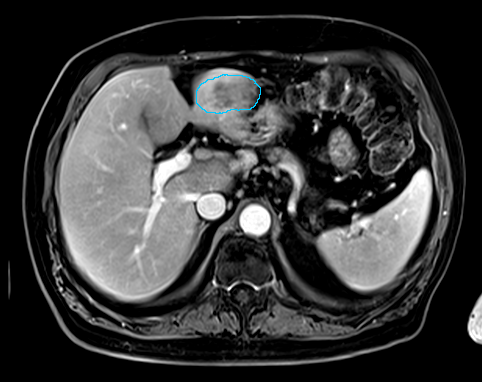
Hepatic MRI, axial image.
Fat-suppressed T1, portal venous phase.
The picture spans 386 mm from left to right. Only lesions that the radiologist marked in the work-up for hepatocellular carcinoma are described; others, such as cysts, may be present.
An observation of 62 mm in segments 2 and 3 is seen. It washes out in the portal venous phase and has an enhancing capsule. This slice passes off its center.
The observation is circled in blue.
On the whole exam it was read as LI-RADS LR-5. Diagnosed as hepatocellular carcinoma on imaging.